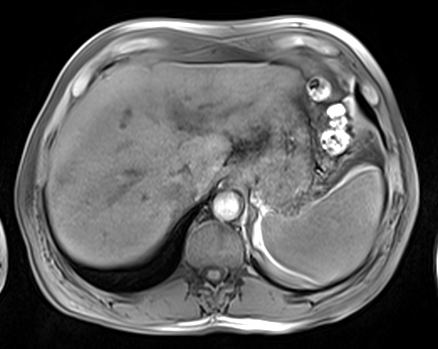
Liver MRI, transverse image.
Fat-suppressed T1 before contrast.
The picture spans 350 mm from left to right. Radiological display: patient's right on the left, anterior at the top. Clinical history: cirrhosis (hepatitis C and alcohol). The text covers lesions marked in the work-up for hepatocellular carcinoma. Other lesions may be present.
Findings: An observation of 32 mm in segment VII is seen. It has low signal on pre-contrast T1.
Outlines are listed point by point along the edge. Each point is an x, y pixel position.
The outline of the observation runs through 177,176 188,176 189,179 199,189 199,195 186,209 169,210 163,205 161,190 168,180.
Summary: Reading of the full exam: LR-5 (definitely HCC). Biopsy: moderately differentiated hepatocellular carcinoma.